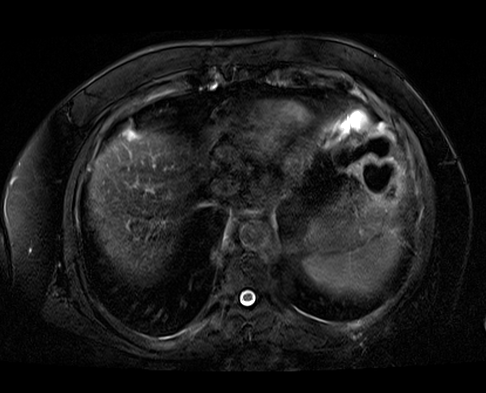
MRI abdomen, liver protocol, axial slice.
T2 with fat suppression.
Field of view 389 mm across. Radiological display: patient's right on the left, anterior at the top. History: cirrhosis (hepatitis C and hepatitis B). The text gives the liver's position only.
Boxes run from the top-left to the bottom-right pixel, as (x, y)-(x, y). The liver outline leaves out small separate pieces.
Bounding box of the liver: (92, 130)-(186, 270).